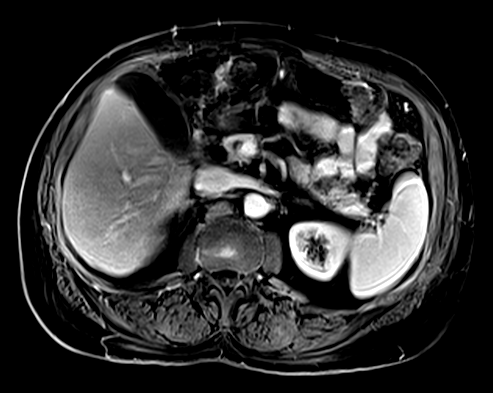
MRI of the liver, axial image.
Portal venous phase T1 with fat suppression.
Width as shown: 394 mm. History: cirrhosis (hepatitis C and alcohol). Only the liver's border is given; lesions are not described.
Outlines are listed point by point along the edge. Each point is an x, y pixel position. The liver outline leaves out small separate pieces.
The outline of the liver runs through 107,93 115,94 134,109 137,116 145,124 155,147 163,152 174,163 187,164 190,166 187,176 187,187 185,189 185,196 182,204 177,209 159,218 153,225 153,229 163,238 163,242 144,256 132,270 124,271 122,273 113,273 92,263 75,247 69,235 68,226 66,224 66,215 64,212 64,182 66,174 79,150 85,143 97,117 100,104.